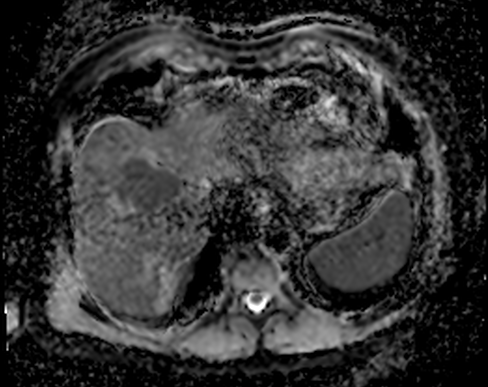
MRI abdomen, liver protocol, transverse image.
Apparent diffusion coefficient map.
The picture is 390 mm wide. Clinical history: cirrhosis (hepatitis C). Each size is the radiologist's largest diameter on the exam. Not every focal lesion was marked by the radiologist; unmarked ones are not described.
- Findings: This image shows a 70 mm lesion in segment VIII. It has a lower ADC than the liver. This slice passes off its center.
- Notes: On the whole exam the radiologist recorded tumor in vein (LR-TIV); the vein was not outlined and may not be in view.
- Impression: Recorded diagnosis: HCC.